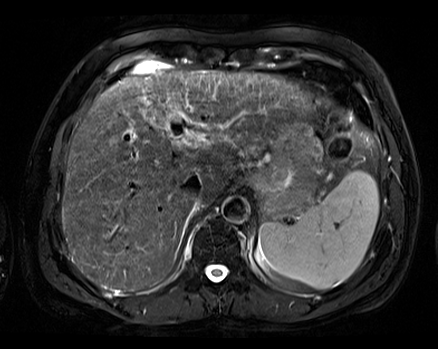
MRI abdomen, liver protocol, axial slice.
Fat-suppressed T2.
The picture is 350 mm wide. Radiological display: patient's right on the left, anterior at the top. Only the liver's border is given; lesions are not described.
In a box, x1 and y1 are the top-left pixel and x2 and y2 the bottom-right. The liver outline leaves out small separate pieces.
Bounding box of the liver: x1=64 y1=72 x2=304 y2=284.